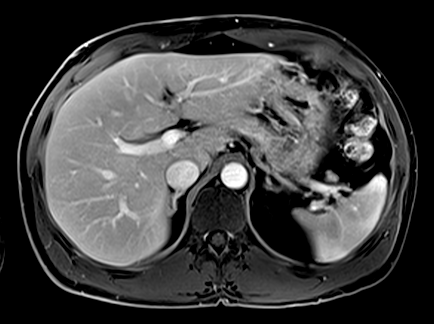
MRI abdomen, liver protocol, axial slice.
Portal venous phase T1 with fat suppression.
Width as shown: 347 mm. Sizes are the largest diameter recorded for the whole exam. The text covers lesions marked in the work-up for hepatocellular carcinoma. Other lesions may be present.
Impression: This patient had no HCC. Chronic liver disease without cirrhosis.
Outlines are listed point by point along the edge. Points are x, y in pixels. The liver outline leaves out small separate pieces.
The liver's border passes through 146,54 170,54 193,59 260,56 272,57 276,61 264,68 252,83 240,104 221,119 196,119 185,114 182,111 179,96 166,80 160,91 160,99 162,105 177,117 177,120 170,125 139,137 123,134 111,135 114,148 125,157 154,157 163,154 205,127 213,127 221,132 221,141 217,151 205,166 201,166 192,157 174,157 165,164 162,170 162,181 166,195 166,224 165,233 159,244 148,254 133,260 103,260 92,254 75,239 52,207 47,191 51,140 60,114 77,93 118,65.